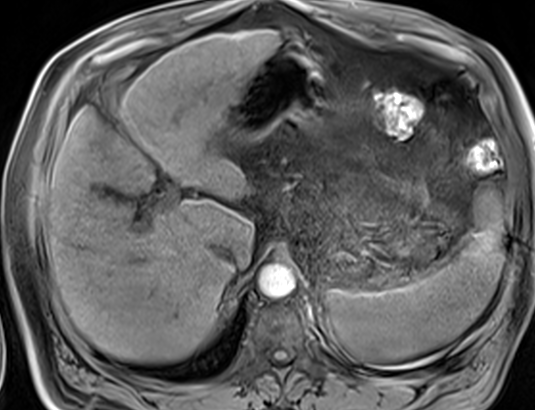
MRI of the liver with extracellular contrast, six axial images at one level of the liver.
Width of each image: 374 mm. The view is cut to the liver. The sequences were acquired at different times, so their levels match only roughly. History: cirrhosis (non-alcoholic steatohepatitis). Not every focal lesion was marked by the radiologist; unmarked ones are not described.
Image 1: Pre-contrast T1 with fat suppression.
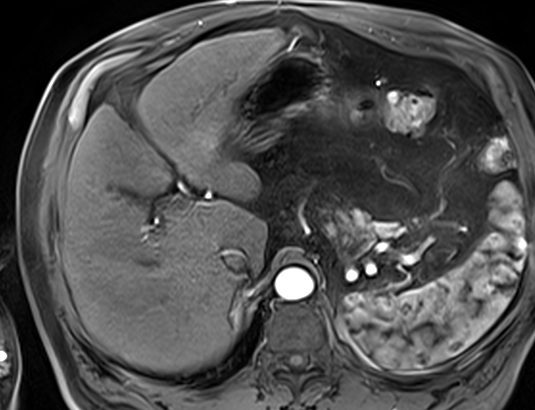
Image 2: Arterial phase T1 with fat suppression.
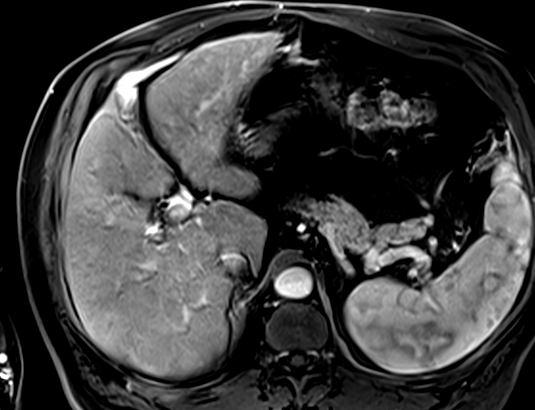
Image 3: Portal venous phase T1 with fat suppression.
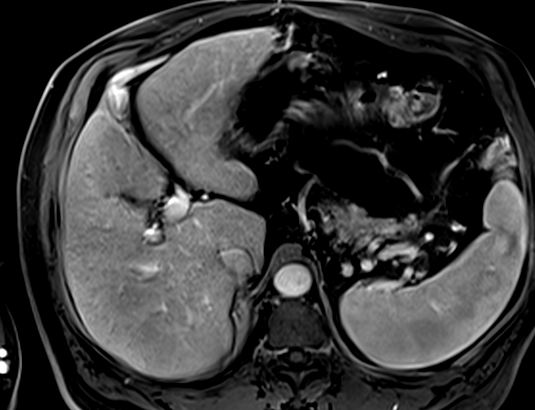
Image 4: Fat-suppressed T1, delayed phase.
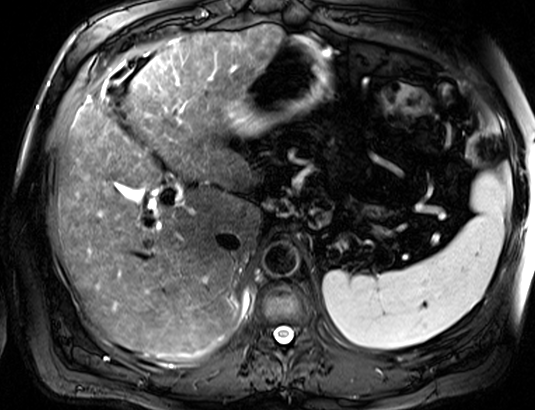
Image 5: T2 with fat suppression.
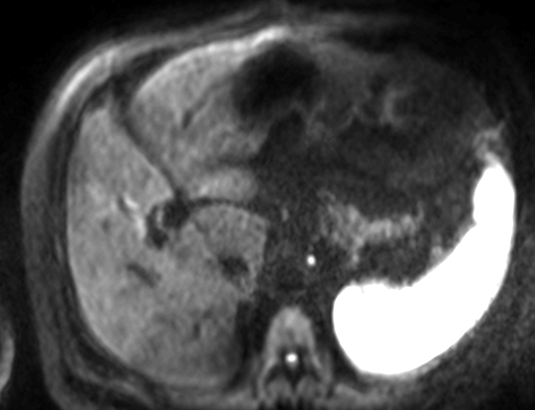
Image 6: Diffusion-weighted, high b-value (b = 600 s/mm²).
Impression: No hepatocellular carcinoma was diagnosed in this patient.